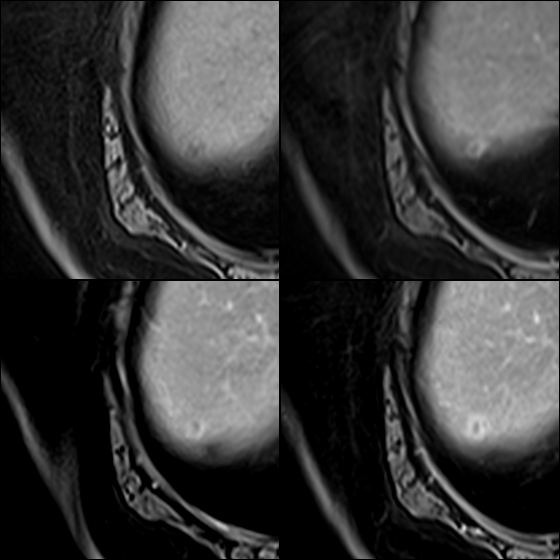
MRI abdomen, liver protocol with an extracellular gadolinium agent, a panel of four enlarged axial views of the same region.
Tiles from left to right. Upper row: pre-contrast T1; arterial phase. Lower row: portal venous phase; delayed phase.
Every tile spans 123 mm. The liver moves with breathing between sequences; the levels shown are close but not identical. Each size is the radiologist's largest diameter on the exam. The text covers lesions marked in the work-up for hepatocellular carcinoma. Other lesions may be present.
{"findings": "This image shows a lesion of 1.2 cm in segment 7. It has low signal on pre-contrast T1. It is darker than the liver in the arterial phase. It has nearly the same signal as the liver in the portal venous phase and is bordered by an enhancing capsule. It shows no washout in the delayed phase. The radiologist also recorded arterial phase hyperenhancement, which is hard to see on these views.",
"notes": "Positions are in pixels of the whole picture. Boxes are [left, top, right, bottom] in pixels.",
"position": "Position of the lesion on the delayed phase tile: [468, 415, 483, 438].", "impression": "Lesion of 1.2 cm in segment 7. Major LI-RADS features recorded: arterial phase hyperenhancement and an enhancing capsule. LI-RADS category LR-4 (probably HCC). The radiologist's working diagnosis was a dysplastic nodule."}